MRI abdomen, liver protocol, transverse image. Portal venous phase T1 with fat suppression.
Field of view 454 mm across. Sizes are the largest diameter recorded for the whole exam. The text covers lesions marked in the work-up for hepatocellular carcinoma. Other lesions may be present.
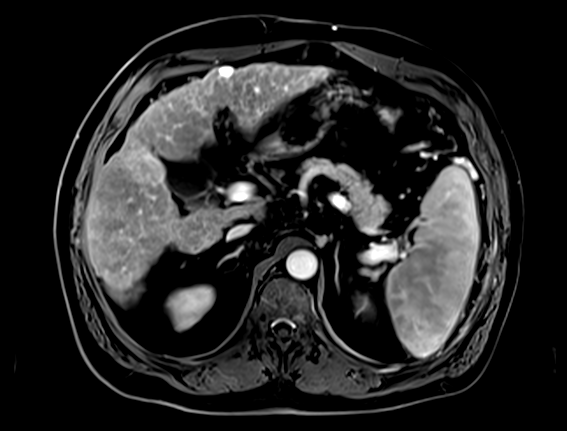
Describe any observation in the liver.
There is a mass of 48 mm in segment 5. It is brighter than the liver in the portal venous phase. An enhancing capsule in the portal venous phase was recorded for this lesion. Washout in the portal venous phase was recorded for this lesion but is not obvious on this image.
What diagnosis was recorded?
On the whole exam it was read as LI-RADS category LR-5 (definitely HCC). Tissue diagnosis: well differentiated HCC.